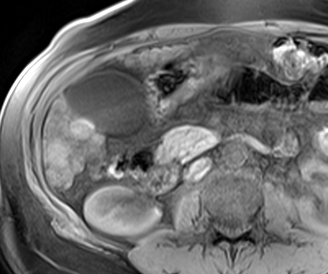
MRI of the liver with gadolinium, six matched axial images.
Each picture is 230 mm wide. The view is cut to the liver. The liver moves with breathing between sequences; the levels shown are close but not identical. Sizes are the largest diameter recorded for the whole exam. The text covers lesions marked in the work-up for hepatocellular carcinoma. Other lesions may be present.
Image 1 of 6: Unenhanced T1 fat-sat. A lesion of 18 mm in segment 6 is brighter than the liver on pre-contrast T1.
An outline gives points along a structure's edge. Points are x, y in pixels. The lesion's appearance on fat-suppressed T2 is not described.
The outline of the 18 mm lesion in segment 6 runs through (79, 118) (86, 120) (94, 127) (92, 134) (86, 138) (77, 138) (72, 131) (72, 122).
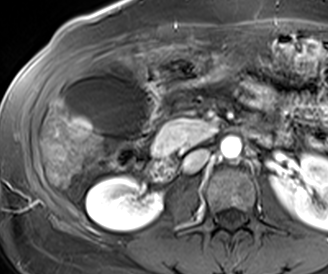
Image 2 of 6: Arterial phase T1 with fat suppression. The 18 mm lesion in segment 6 is hyperintense in the arterial phase. The outline of the 18 mm lesion in segment 6 runs through (77, 118) (86, 119) (91, 126) (88, 136) (81, 141) (75, 140) (69, 134) (69, 125).
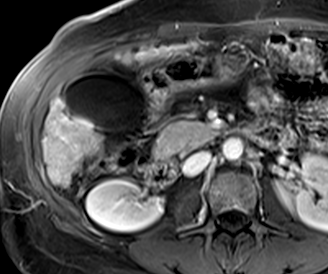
Image 3 of 6: Portal venous phase T1 with fat suppression. The 18 mm lesion in segment 6 has no correlate in the portal venous phase.
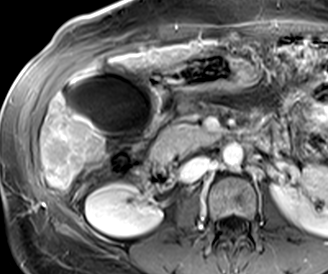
Image 4 of 6: Delayed phase T1 with fat suppression. The 18 mm lesion in segment 6 is partly darker than the liver in the delayed phase (subtle washout). The outline of the 18 mm lesion in segment 6 runs through (76, 117) (84, 117) (91, 126) (91, 131) (84, 139) (77, 139) (69, 134) (69, 124).
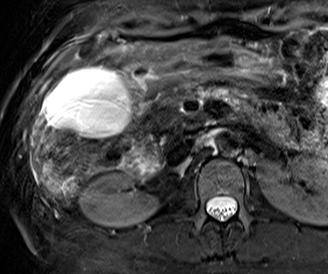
Image 5 of 6: T2 with fat suppression.
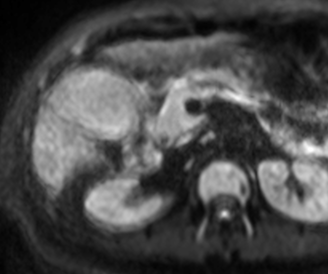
Image 6 of 6: DWI at high b-value (b = 600). The 18 mm lesion in segment 6 is not visible on high b-value diffusion.
LR-5 (definitely HCC). Diagnosed as hepatocellular carcinoma on imaging. A further lesion of 21 mm in segment 6 is also in view (LR-5, HCC by imaging).